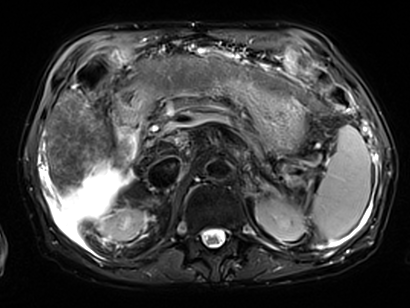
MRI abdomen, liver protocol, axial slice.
T2 with fat suppression.
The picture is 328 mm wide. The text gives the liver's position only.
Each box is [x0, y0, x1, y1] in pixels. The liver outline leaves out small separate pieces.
Bounding box of the liver: [51, 92, 111, 187]. A separate part of the liver in this plane: [140, 58, 320, 106].